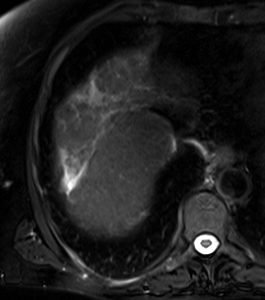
Hepatic MRI with an extracellular gadolinium agent, six axial images at one level of the liver.
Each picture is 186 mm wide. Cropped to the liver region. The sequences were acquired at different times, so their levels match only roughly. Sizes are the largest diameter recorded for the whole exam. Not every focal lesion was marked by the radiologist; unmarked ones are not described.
(1/6) T2 with fat suppression.
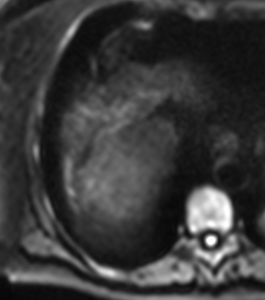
(2/6) DWI at high b-value (b = 600 s/mm²).
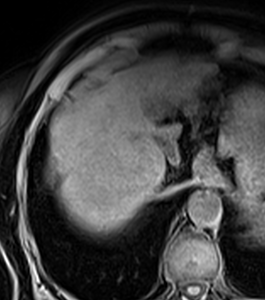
(3/6) Pre-contrast T1 with fat suppression.
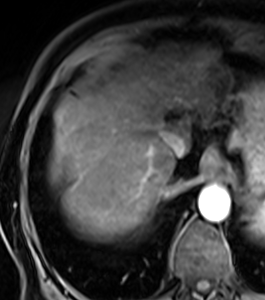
(4/6) Fat-suppressed T1, arterial phase.
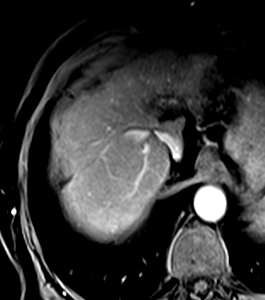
(5/6) T1 fat-sat after contrast, portal venous phase.
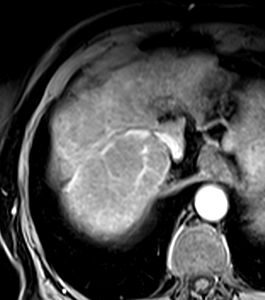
(6/6) Delayed phase T1 with fat suppression.
No HCC was found on this exam. The liver is cirrhotic.